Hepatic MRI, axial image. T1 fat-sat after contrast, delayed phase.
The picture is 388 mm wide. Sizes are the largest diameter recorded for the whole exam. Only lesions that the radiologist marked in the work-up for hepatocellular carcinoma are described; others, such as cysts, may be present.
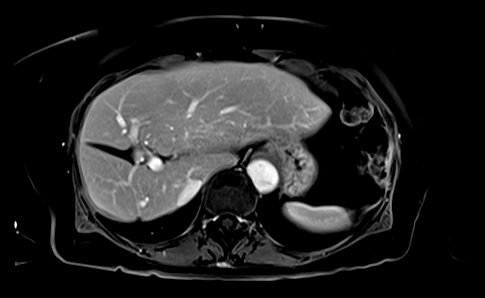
Conclusion: No HCC was found on this exam. No cirrhosis was recorded.